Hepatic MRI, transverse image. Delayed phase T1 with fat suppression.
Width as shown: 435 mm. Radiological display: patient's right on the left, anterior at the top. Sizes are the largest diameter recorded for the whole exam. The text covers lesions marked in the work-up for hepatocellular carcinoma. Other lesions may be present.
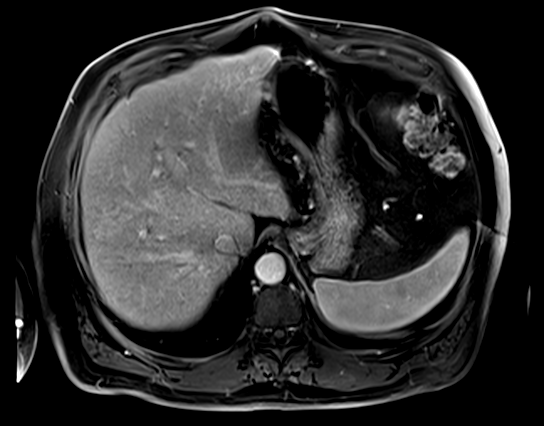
Impression: No hepatocellular carcinoma was diagnosed in this patient. The liver is cirrhotic.